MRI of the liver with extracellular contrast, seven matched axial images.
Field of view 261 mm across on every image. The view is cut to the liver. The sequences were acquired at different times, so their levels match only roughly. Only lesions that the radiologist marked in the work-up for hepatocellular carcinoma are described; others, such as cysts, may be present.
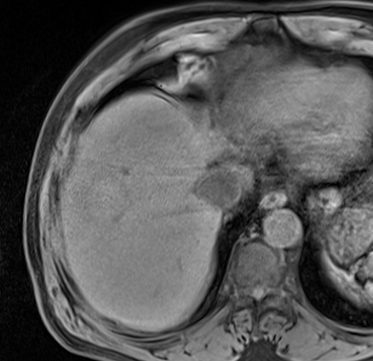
Image 1 of 7: Fat-suppressed T1 before contrast. A 3.7 cm lesion in segment 8 is about isointense to the liver on pre-contrast T1.
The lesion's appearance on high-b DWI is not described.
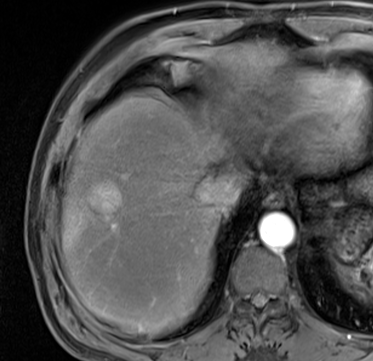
Image 2 of 7: Arterial phase T1 with fat suppression. The lesion shows arterial phase hyperenhancement.
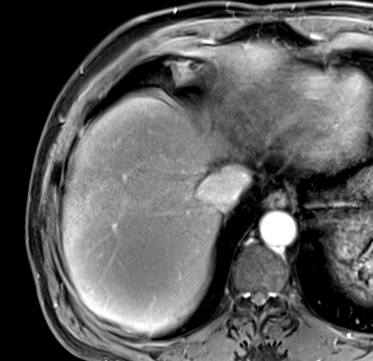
Image 3 of 7: T1 fat-sat after contrast, portal venous phase. The lesion has nearly the same signal as the liver in the portal venous phase.
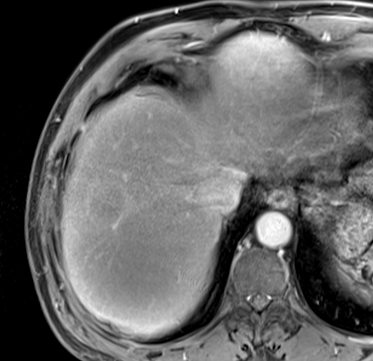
Image 4 of 7: Fat-suppressed T1, delayed phase. The lesion shows subtle washout in the delayed phase and has an enhancing capsule.
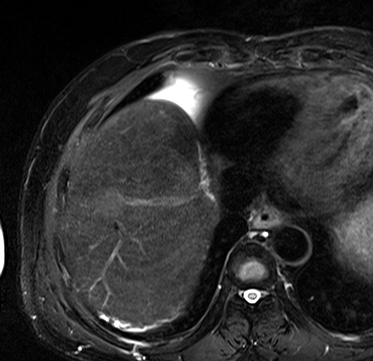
Image 5 of 7: Fat-suppressed T2. The lesion is mildly hyperintense on T2.
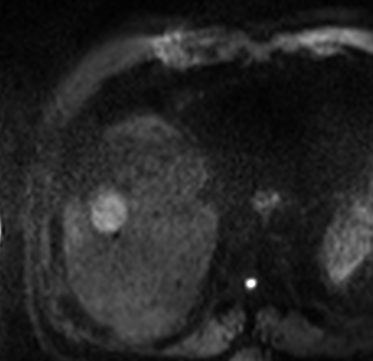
Image 6 of 7: DWI at high b-value, b600.
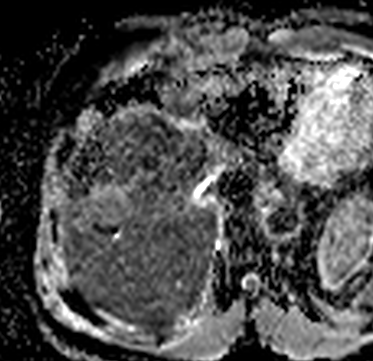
Image 7 of 7: Apparent diffusion coefficient map. The lesion has a higher ADC than the liver.
{"impression": "3.7 cm segment 8 lesion. Major features: arterial phase hyperenhancement, washout and an enhancing capsule. LR-5 (definitely HCC). Biopsy showed moderately differentiated hepatocellular carcinoma."}